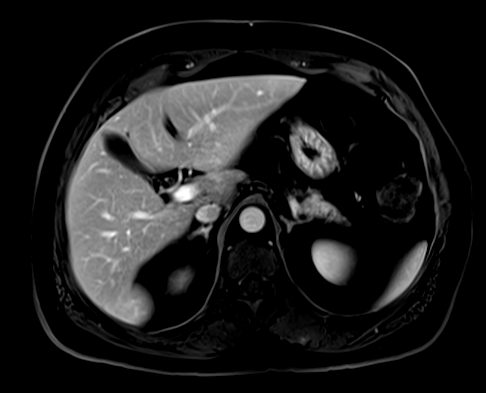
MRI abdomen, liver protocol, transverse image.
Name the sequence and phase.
Delayed phase T1 with fat suppression.
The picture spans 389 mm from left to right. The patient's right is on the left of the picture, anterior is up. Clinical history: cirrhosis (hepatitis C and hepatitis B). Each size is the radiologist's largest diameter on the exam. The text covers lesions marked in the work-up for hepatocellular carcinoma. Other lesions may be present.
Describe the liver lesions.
There is a 5.0 cm observation in segments VI and VII. It is about isointense to the liver in the delayed phase. This slice passes off its center. The radiologist also recorded an enhancing capsule in the delayed phase.
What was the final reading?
On the whole exam it was read as LR-5 (definitely HCC). Diagnosed as hepatocellular carcinoma on imaging.